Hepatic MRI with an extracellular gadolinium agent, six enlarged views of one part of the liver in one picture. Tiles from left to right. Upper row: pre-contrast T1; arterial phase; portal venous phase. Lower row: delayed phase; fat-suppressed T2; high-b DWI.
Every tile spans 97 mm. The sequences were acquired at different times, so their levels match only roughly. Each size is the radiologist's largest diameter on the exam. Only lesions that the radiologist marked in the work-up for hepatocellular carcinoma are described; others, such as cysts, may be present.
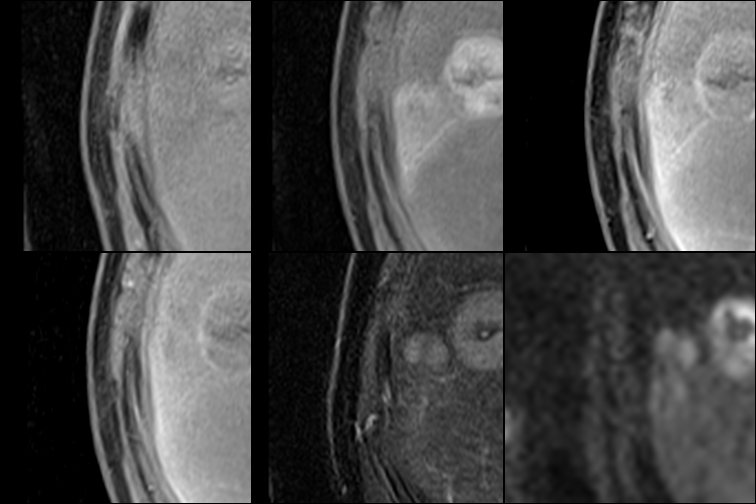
Reading: There is an observation of 21 mm in segment VIII. It is about isointense to the liver on pre-contrast T1. It enhances more than the liver in the arterial phase. It has nearly the same signal as the liver in the portal venous phase and has an enhancing capsule. It shows subtle washout in the delayed phase. It has high signal on T2.
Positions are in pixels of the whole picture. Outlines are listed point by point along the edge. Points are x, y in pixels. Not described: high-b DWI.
On the fat-suppressed T2 tile, the outline of the 21 mm observation in segment VIII runs through (429, 332) (435, 332) (447, 348) (449, 368) (446, 371) (415, 366) (406, 359) (406, 346) (413, 334). Outline of the 21 mm observation in segment VIII on the delayed phase tile: (169, 328) (185, 330) (189, 337) (187, 360) (176, 373) (160, 371) (153, 359) (157, 338).
Conclusion: Observation of 21 mm in segment VIII. Major features: arterial phase hyperenhancement, washout and an enhancing capsule. LI-RADS category LR-5 (definitely HCC). Diagnosed as hepatocellular carcinoma on imaging. Another marked finding is a 37 mm segment VIII observation (LR-5, biopsy-proven HCC).